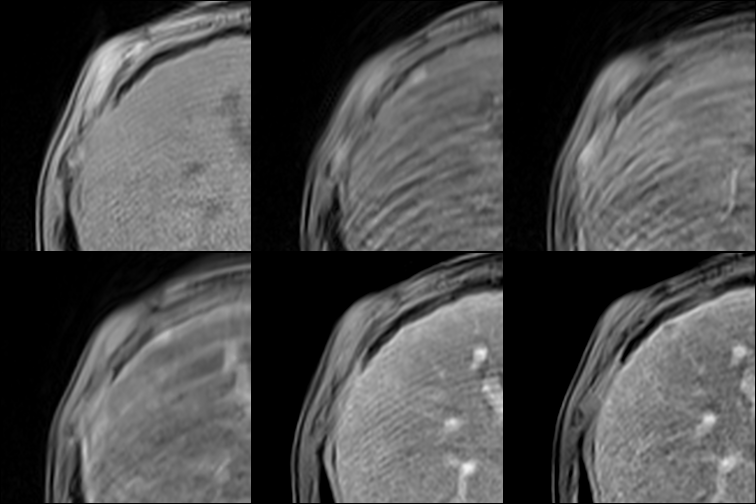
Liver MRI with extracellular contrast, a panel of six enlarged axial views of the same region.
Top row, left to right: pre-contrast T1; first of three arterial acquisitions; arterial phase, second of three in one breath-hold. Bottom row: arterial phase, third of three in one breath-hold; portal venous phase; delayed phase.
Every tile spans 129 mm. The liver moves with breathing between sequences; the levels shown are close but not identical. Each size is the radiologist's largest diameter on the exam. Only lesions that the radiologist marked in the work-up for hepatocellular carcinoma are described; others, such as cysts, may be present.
- Findings: There is an observation of 11 mm in segment V. It is hyperenhancing in the arterial phase. It is about isointense to the liver in the delayed phase and is bordered by an enhancing capsule. It is not visible on pre-contrast T1 or in the portal venous phase. The radiologist also recorded washout in the delayed phase, which is at most subtle on these views.
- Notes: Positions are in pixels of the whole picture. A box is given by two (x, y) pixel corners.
- Position: Position of the observation on the first arterial phase tile: (409, 71)-(426, 85).
- Impression: Observation of 11 mm in segment V. LI-RADS category LR-5 (definitely HCC). HCC by imaging criteria.